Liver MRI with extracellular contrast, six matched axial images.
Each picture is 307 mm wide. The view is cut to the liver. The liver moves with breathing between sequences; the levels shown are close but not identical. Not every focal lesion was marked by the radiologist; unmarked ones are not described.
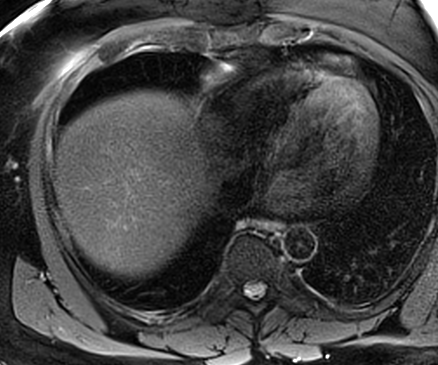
1. Fat-suppressed T2.
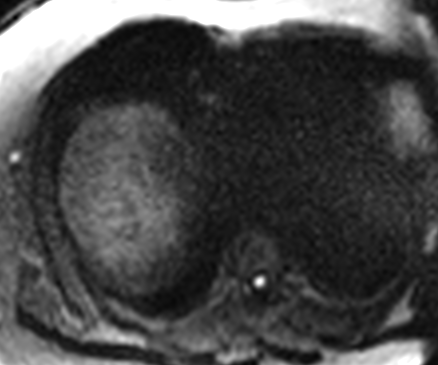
2. Diffusion-weighted, high b-value, b800.
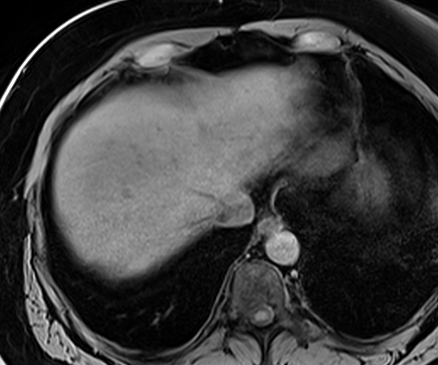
3. Unenhanced T1 fat-sat.
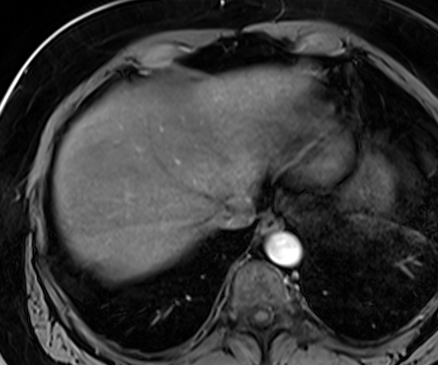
4. Fat-suppressed T1, arterial phase.
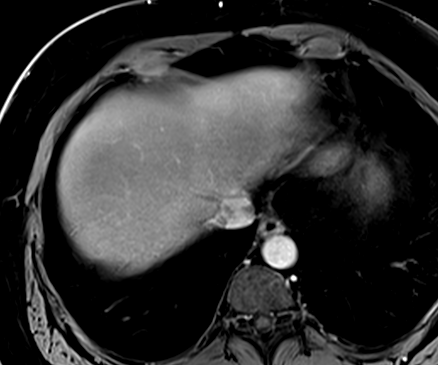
5. T1 fat-sat after contrast, portal venous phase.
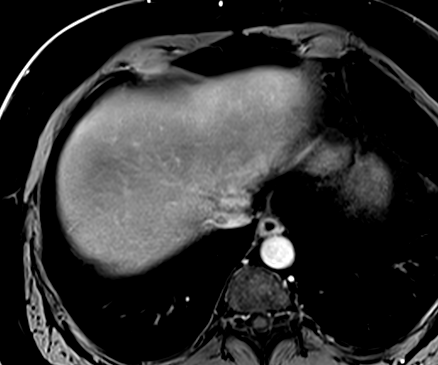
6. T1 fat-sat after contrast, delayed phase.
IMPRESSION: No hepatocellular carcinoma was diagnosed in this patient. Known cirrhosis.